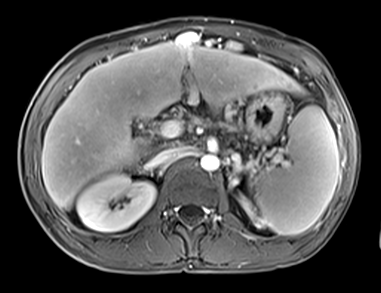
MRI of the liver, axial slice.
T1 fat-sat after contrast, delayed phase.
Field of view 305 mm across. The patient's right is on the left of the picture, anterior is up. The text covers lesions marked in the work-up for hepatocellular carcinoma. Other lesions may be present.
Conclusion: No hepatocellular carcinoma was diagnosed in this patient. Known cirrhosis.